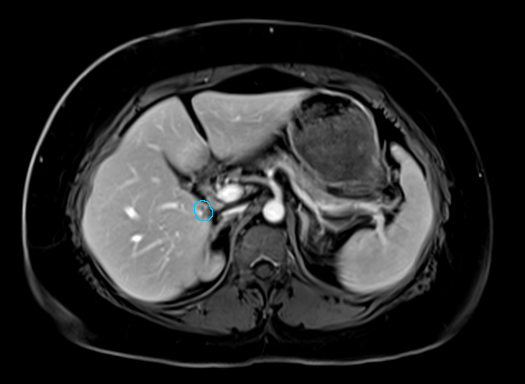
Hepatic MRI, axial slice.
Fat-suppressed T1, portal venous phase.
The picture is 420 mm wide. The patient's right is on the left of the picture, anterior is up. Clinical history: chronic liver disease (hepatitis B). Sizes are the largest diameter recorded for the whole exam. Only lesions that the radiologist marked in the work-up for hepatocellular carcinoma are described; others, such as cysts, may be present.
Description: There is a 14 mm segment V nodule. It is darker than the liver in the portal venous phase and has no enhancing capsule.
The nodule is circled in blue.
Conclusion: With all sequences, the radiologist's category is LR-2 (probably benign). Recorded as a hemangioma.